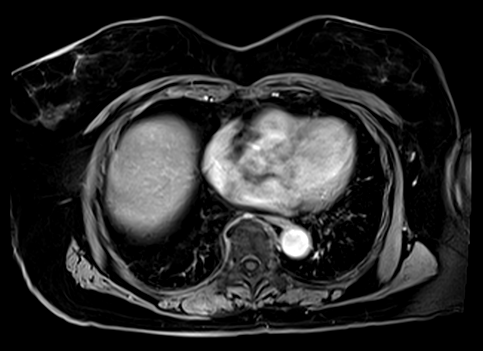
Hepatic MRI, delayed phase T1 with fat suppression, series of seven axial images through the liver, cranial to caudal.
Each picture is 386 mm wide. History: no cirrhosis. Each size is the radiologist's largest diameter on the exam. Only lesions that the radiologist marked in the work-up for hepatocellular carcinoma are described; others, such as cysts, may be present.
1.
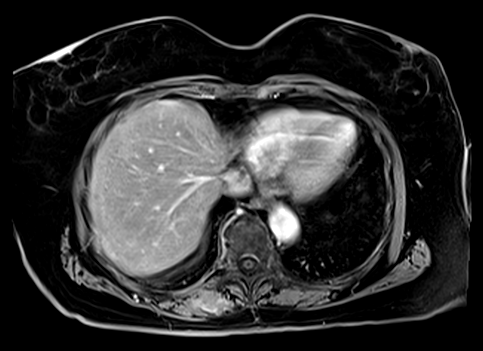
2.
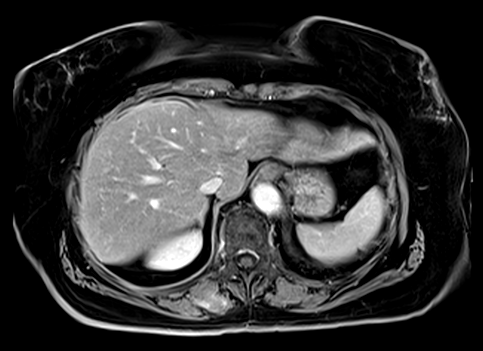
3.
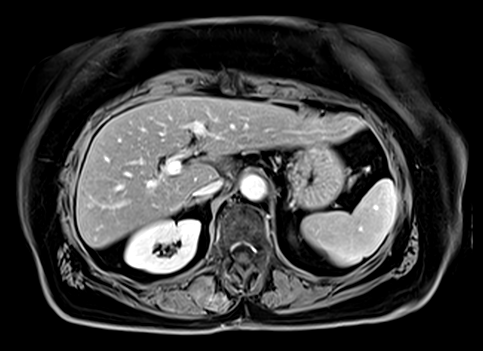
4.
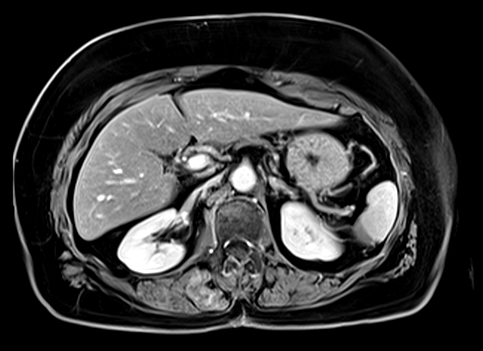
5.
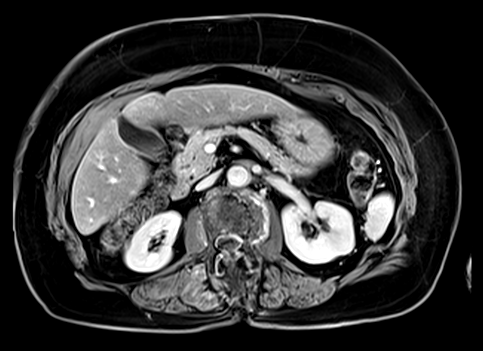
6.
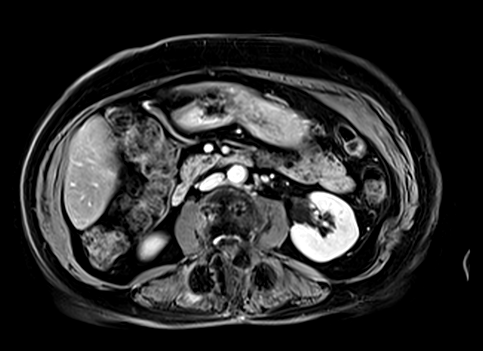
7.
- Impression: No hepatocellular carcinoma was diagnosed in this patient.